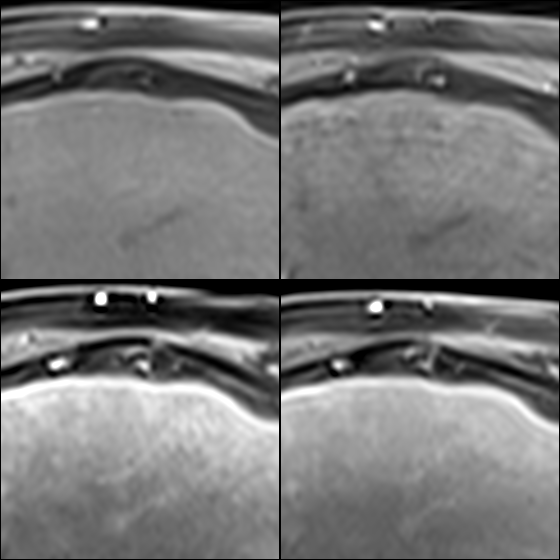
MRI of the liver with extracellular contrast, four enlarged views of one part of the liver in one picture.
Top row, left to right: pre-contrast T1; arterial phase. Bottom row: portal venous phase; delayed phase.
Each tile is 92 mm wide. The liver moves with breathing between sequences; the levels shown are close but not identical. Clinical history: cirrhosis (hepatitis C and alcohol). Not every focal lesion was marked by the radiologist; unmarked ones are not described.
No hepatocellular carcinoma was diagnosed in this patient.